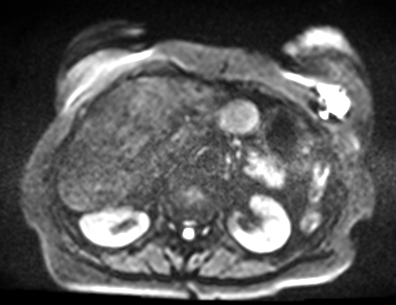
Liver MRI, axial slice.
Diffusion-weighted, high b-value (b = 800).
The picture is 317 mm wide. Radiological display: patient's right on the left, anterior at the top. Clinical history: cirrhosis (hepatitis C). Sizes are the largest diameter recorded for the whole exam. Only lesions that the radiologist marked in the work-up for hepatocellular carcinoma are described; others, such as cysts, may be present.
Findings: This image shows a lesion of 3.2 cm in the liver. It is hyperintense on high b-value diffusion.
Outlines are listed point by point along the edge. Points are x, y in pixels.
The outline of the lesion runs through 239,99 249,101 258,112 258,122 251,129 242,133 236,133 234,131 224,129 221,124 221,110 227,104.
IMPRESSION: On the whole exam it was read as LI-RADS category LR-5 (definitely HCC). Tissue diagnosis: moderately differentiated HCC.